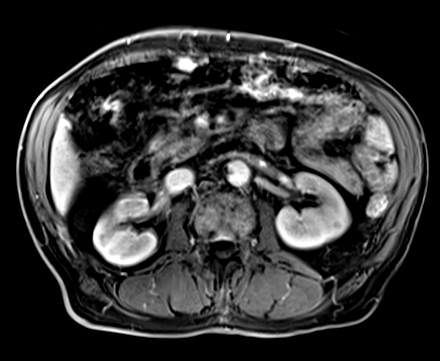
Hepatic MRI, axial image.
T1 fat-sat after contrast, portal venous phase.
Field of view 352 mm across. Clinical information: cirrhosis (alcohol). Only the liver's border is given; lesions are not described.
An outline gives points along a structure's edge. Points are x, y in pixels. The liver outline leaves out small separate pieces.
The outline of the liver runs through (63, 111) (65, 111) (73, 129) (86, 142) (92, 145) (97, 155) (97, 172) (94, 180) (74, 196) (70, 201) (65, 214) (59, 212) (57, 208) (57, 204) (53, 197) (53, 191) (50, 187) (49, 178) (49, 165) (53, 151) (54, 129).